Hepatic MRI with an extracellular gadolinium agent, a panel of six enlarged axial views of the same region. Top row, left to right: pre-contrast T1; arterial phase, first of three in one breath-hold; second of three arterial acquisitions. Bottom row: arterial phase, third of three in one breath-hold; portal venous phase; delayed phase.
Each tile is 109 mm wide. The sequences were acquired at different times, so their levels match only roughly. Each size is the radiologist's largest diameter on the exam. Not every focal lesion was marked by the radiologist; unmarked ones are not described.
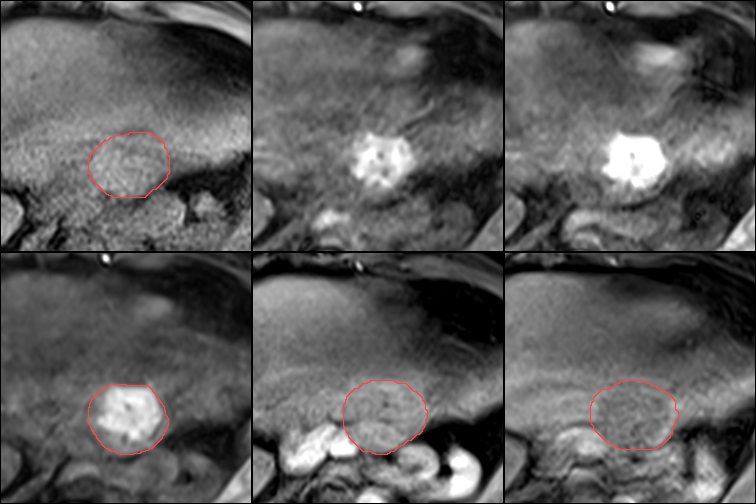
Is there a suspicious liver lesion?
A 37 mm lesion in segment II is seen. It has nearly the same signal as the liver on pre-contrast T1. It shows arterial phase hyperenhancement. It is brighter than the liver in the portal venous phase and has no enhancing capsule. It is about isointense to the liver in the delayed phase. The radiologist also recorded washout, which is at most subtle on these views.
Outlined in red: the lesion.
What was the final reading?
Lesion of 37 mm in segment II. Major LI-RADS features recorded: arterial phase hyperenhancement and washout. LR-5, definitely HCC. Diagnosed as hepatocellular carcinoma on imaging.